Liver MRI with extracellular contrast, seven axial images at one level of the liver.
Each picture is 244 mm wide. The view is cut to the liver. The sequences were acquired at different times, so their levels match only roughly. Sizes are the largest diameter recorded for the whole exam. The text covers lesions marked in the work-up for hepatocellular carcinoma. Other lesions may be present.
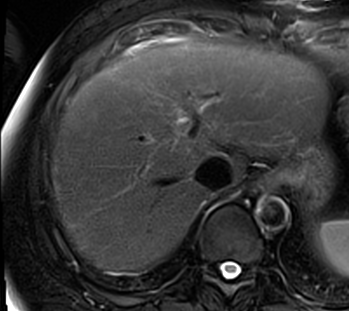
(1/7) T2 fat-sat. A 35 mm lesion in segment 8 is mildly hyperintense on T2.
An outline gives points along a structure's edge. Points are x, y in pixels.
Outline of the lesion in segment 8: 74,101 82,103 83,108 96,117 94,127 89,131 87,138 80,137 62,124 62,120.
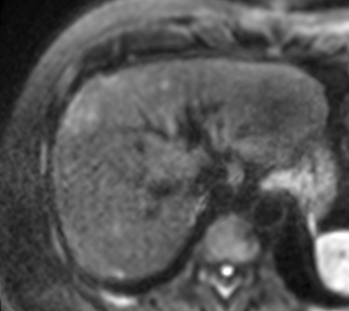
(2/7) Diffusion-weighted, high b-value (b = 800). The lesion in segment 8 is brighter than the liver on high b-value diffusion. The outline of the lesion in segment 8 runs through 78,104 91,104 100,111 98,125 86,135 72,135 62,123 63,117 69,108.
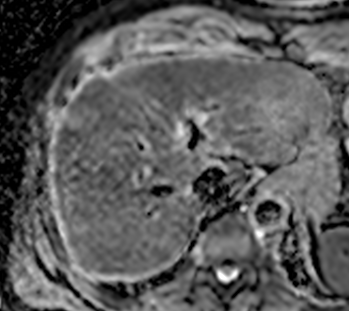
(3/7) ADC map. The lesion in segment 8 is visible on the ADC map. The outline of the lesion in segment 8 runs through 82,100 91,106 100,107 100,119 92,133 67,130 65,122 67,108.
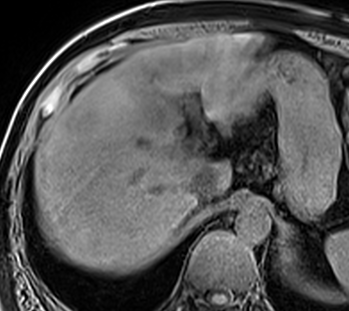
(4/7) Fat-suppressed T1 before contrast. The lesion in segment 8 has nearly the same signal as the liver on pre-contrast T1. The outline of the lesion in segment 8 runs through 78,103 90,106 97,112 100,127 93,130 91,134 84,134 81,136 67,130 66,117 71,112 71,108.
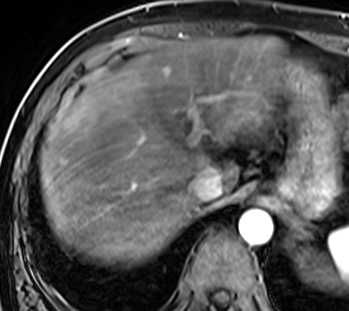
(5/7) T1 fat-sat after contrast, arterial phase. The lesion in segment 8 is hyperenhancing in the arterial phase. Outline of the lesion in segment 8: 82,99 92,99 94,101 95,122 88,132 79,133 70,131 65,127 64,122 66,119 70,119 79,110.
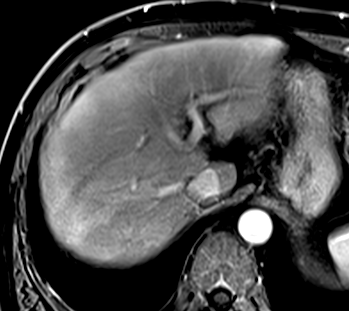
(6/7) T1 fat-sat after contrast, portal venous phase. The lesion in segment 8 is brighter than the liver in the portal venous phase and shows no capsule. The outline of the lesion in segment 8 runs through 91,91 95,95 96,102 95,122 85,128 64,129 62,123 67,109.
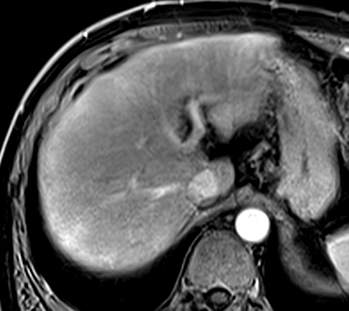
(7/7) Delayed phase T1 with fat suppression. The lesion in segment 8 is brighter than the liver in the delayed phase. The outline of the lesion in segment 8 runs through 84,103 88,104 90,115 88,126 86,128 86,136 82,136 77,131 72,131 62,125 69,111 76,107 80,107.
The radiologist also recorded washout, which is hard to see on these images. Major LI-RADS features recorded: arterial phase hyperenhancement and washout. Further features on the exam: fat in the lesion. LI-RADS category LR-5 (definitely HCC). Tissue diagnosis: well differentiated HCC. A further lesion of 9 mm in segment 4 is also in view (LR-4, presumed dysplastic nodule).